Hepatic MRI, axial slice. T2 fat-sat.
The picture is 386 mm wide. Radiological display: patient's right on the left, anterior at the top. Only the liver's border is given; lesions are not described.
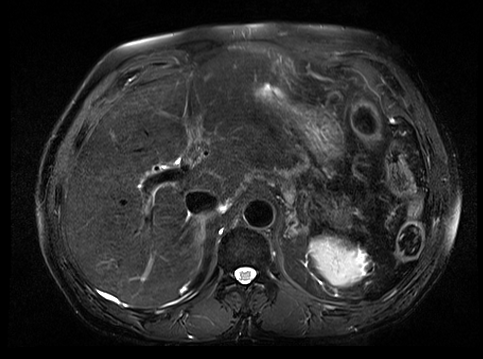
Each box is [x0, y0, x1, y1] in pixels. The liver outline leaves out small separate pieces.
The liver lies within [63, 52, 296, 301].